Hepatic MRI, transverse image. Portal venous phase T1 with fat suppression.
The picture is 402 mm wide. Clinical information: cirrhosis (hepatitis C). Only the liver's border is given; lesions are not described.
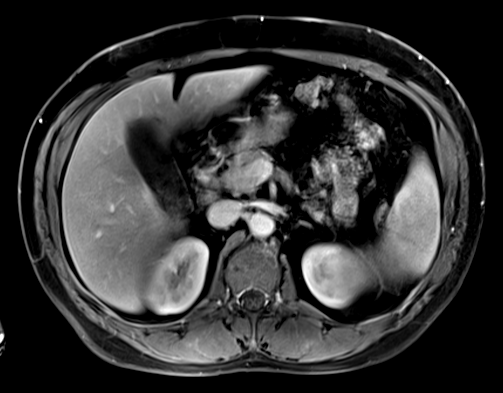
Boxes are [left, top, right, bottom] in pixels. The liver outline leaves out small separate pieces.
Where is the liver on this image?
Bounding box of the liver: [65, 68, 262, 310].